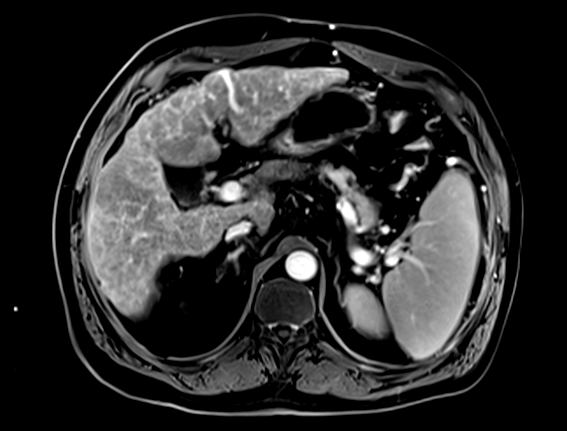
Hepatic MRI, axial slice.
Fat-suppressed T1, delayed phase.
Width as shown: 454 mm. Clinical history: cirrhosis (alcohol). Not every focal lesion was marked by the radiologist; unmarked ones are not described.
FINDINGS: This image shows a 48 mm segment 5 mass. It has nearly the same signal as the liver in the delayed phase and has an enhancing capsule. It is cut away from its widest part here. The radiologist also recorded washout in the delayed phase, which is at most subtle on this image.